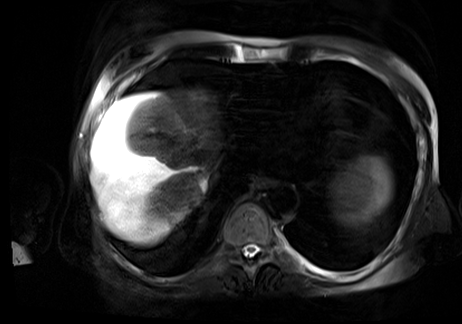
MRI abdomen, liver protocol, T2 with fat suppression, series of seven axial images through the liver, cranial to caudal.
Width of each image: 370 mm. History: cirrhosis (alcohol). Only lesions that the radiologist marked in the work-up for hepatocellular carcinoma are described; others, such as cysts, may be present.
(1/7)
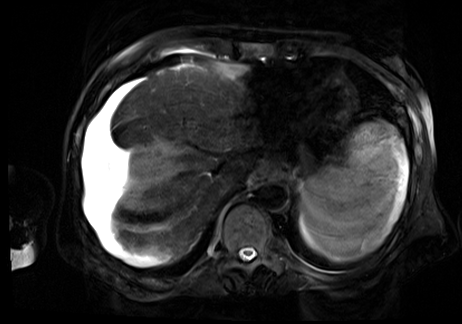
(2/7)
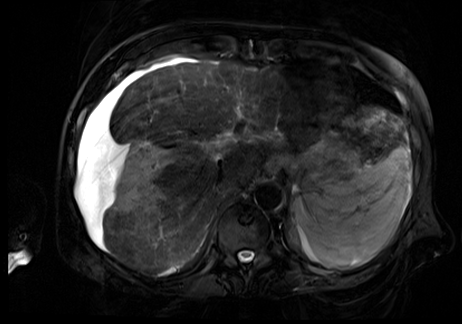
(3/7)
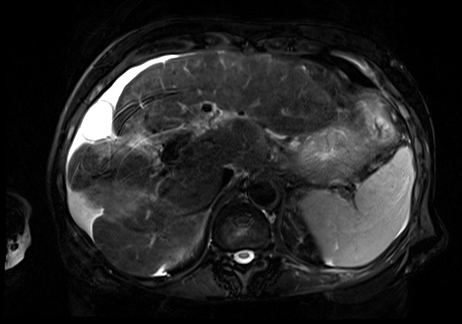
(4/7)
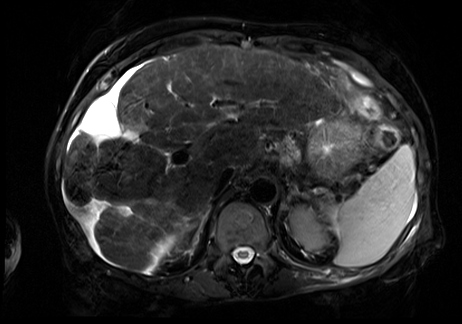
(5/7)
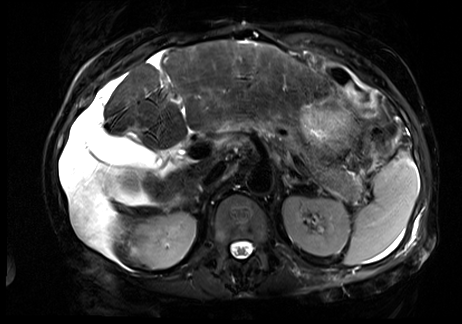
(6/7)
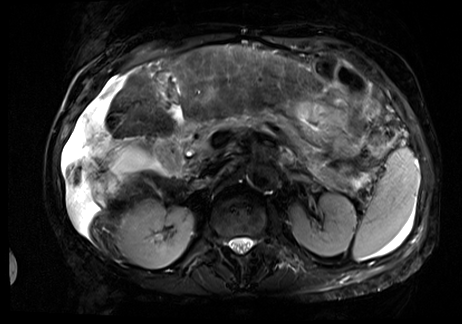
(7/7)
Summary: This patient had no HCC.